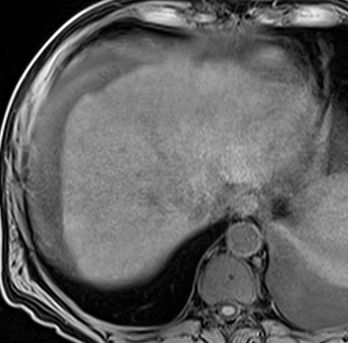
MRI of the liver with gadolinium, eight matched axial images.
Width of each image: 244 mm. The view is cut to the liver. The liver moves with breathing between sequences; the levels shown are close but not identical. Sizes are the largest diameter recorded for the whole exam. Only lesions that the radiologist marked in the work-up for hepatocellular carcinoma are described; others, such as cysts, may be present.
Image 1 of 8: Pre-contrast T1 with fat suppression. A 2.8 cm segment 8 nodule is about isointense to the liver on pre-contrast T1.
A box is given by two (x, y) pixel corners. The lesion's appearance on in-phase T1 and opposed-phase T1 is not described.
Bounding box of the nodule: (167, 181)-(193, 210).
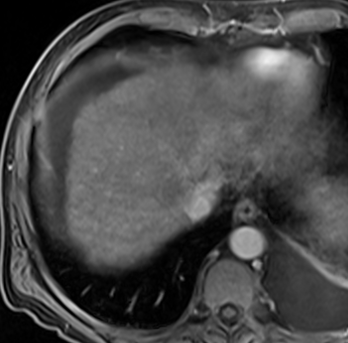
Image 2 of 8: Fat-suppressed T1, arterial phase. The nodule is darker than the liver in the arterial phase. The nodule lies within (163, 178)-(185, 207).
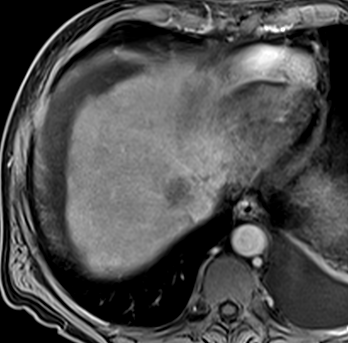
Image 3 of 8: Fat-suppressed T1, portal venous phase. The nodule is darker than the liver in the portal venous phase. Bounding box of the nodule: (164, 177)-(193, 209).
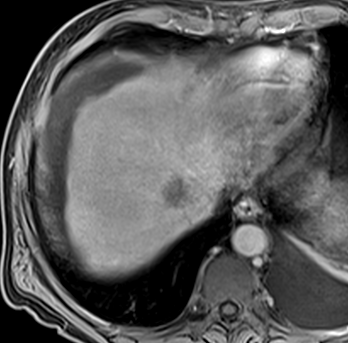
Image 4 of 8: Delayed phase T1 with fat suppression. The nodule is darker than the liver in the delayed phase. Bounding box of the nodule: (166, 177)-(188, 205).
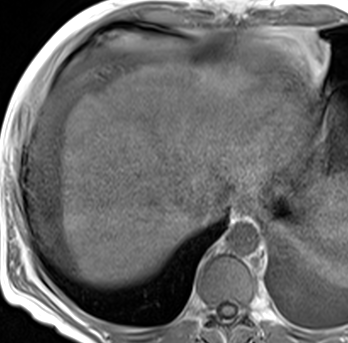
Image 5 of 8: T1 in-phase.
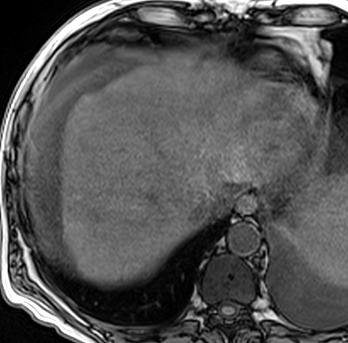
Image 6 of 8: T1 out-of-phase.
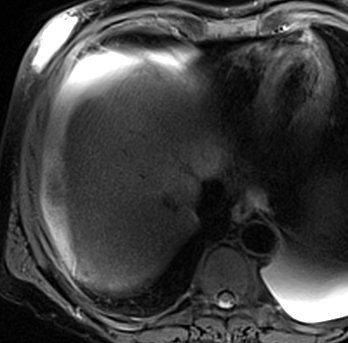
Image 7 of 8: Fat-suppressed T2. The nodule is mildly hyperintense on T2. Position of the nodule: (167, 177)-(196, 200).
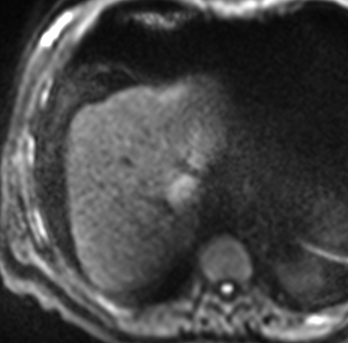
Image 8 of 8: Diffusion-weighted, high b-value (b = 800 s/mm²). The nodule is brighter than the liver on high b-value diffusion. Bounding box of the nodule: (169, 179)-(193, 210).
The radiologist also recorded an enhancing capsule. Arterial phase hyperenhancement was recorded for this lesion but is not obvious on these images. It is cut away from its widest part on these views. Major features: arterial phase hyperenhancement and an enhancing capsule. Also recorded: necrosis. LR-5 (definitely HCC). Biopsy: hepatocellular carcinoma.